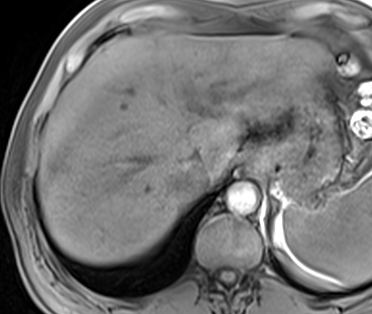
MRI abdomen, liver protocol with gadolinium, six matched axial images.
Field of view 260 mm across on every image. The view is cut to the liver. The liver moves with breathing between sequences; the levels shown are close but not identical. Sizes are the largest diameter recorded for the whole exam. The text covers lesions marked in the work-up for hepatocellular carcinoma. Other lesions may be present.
1. Pre-contrast T1 with fat suppression. A 3.2 cm observation in segment 7 is hypointense on pre-contrast T1.
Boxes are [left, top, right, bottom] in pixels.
Bounding box of the observation: [160, 164, 207, 201].
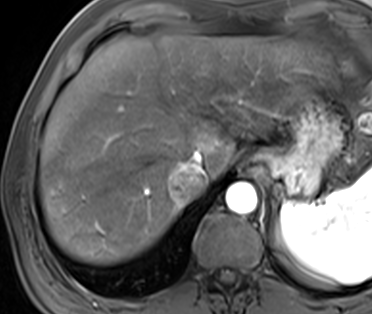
2. Arterial phase T1 with fat suppression. The observation shows arterial phase hyperenhancement. Position of the observation: [168, 164, 207, 207].
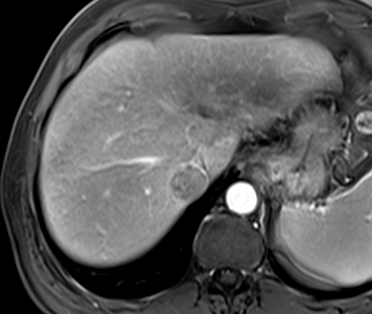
3. Fat-suppressed T1, portal venous phase. The observation washes out in the portal venous phase. Position of the observation: [168, 163, 208, 201].
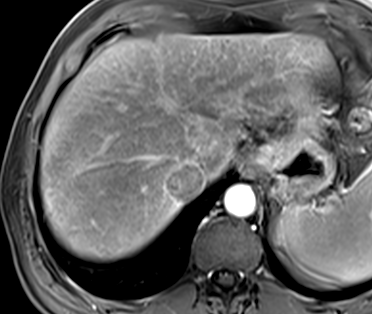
4. T1 fat-sat after contrast, delayed phase. The observation washes out in the delayed phase and is bordered by an enhancing capsule. Bounding box of the observation: [165, 163, 205, 202].
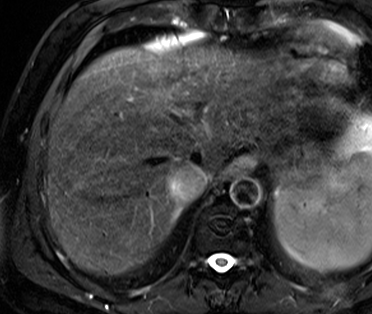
5. T2 fat-sat. The observation is hyperintense on T2. The observation lies within [165, 164, 206, 206].
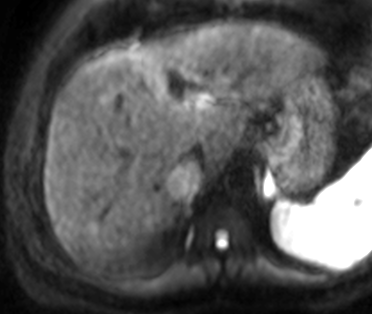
6. Diffusion-weighted, high b-value (b = 600 s/mm²). The observation is brighter than the liver on high b-value diffusion. Bounding box of the observation: [168, 161, 203, 201].
{"impression": "3.2 cm segment 7 observation. Major features: arterial phase hyperenhancement, washout and an enhancing capsule. LI-RADS LR-5. Biopsy showed moderately differentiated hepatocellular carcinoma."}